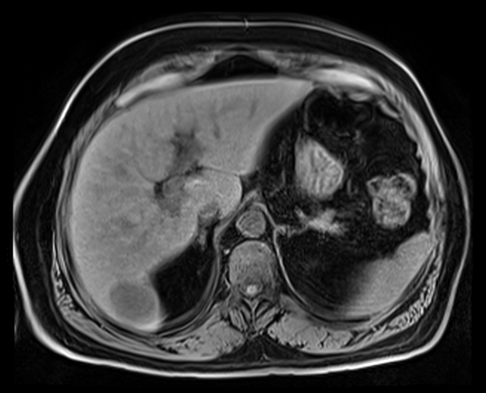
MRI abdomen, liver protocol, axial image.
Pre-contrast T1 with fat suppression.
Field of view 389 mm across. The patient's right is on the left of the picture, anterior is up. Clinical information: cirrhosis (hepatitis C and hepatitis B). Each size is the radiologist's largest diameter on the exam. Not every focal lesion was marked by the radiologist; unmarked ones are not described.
Lesion of 50 mm in segments 6 and 7. It is hypointense on pre-contrast T1.
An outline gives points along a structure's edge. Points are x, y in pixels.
Outline of the lesion: 120,280 138,282 145,288 148,288 154,295 156,301 156,318 151,324 126,321 114,312 111,286. Reading of the full exam: LI-RADS LR-5. Diagnosed as hepatocellular carcinoma on imaging.